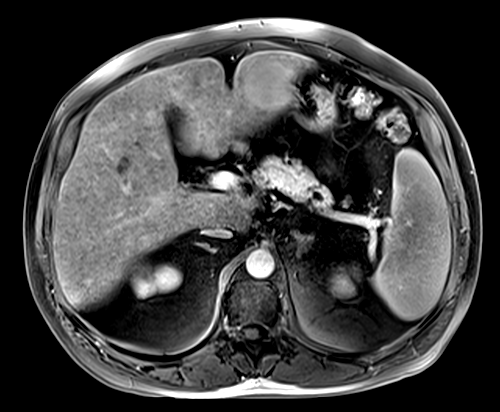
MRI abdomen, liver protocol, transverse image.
T1 fat-sat after contrast, delayed phase.
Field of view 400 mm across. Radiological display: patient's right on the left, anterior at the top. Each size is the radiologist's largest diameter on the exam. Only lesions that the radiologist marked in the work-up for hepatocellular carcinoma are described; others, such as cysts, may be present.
42 mm segment 3 observation. It is about isointense to the liver in the delayed phase. An enhancing capsule in the delayed phase was recorded for this lesion. Washout in the delayed phase was recorded for this lesion and is subtle at most on this image.
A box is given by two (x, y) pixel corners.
Position of the observation: (248, 65)-(290, 106). With all sequences, the radiologist's category is LI-RADS category LR-5 (definitely HCC). HCC by imaging criteria.